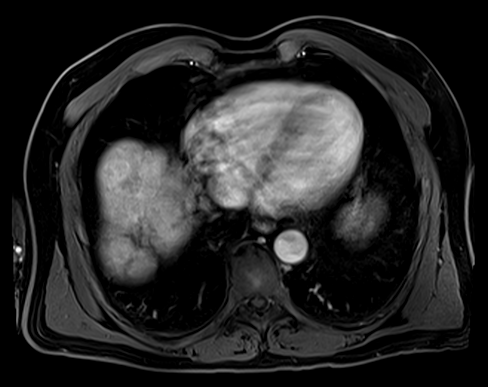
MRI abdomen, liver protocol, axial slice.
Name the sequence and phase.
Portal venous phase T1 with fat suppression.
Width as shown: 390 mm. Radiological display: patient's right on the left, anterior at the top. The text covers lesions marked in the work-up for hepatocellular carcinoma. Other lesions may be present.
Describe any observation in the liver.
7.0 cm segment 8 mass. It is brighter than the liver in the portal venous phase. It is cut away from its widest part here. The radiologist also recorded an enhancing capsule in the portal venous phase. Washout in the portal venous phase was recorded for this lesion but is not obvious on this image.
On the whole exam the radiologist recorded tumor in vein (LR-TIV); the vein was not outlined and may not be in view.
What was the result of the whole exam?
Recorded as hepatocellular carcinoma.